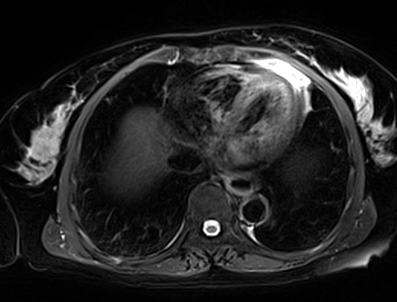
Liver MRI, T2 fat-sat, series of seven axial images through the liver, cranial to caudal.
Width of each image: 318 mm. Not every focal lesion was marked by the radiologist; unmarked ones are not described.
Image 1 of 7
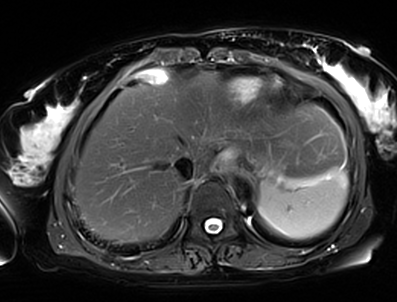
Image 2 of 7
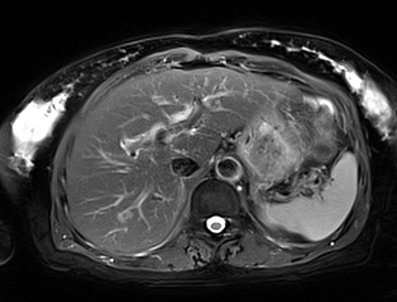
Image 3 of 7: A lesion of 14 mm in segment 6 has high signal on T2.
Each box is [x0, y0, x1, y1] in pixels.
The lesion lies within [118, 211, 132, 222].
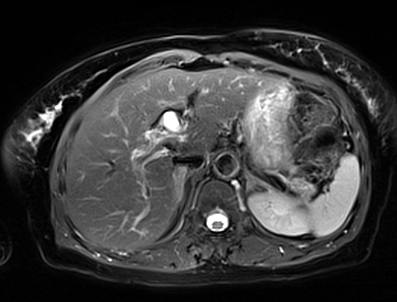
Image 4 of 7
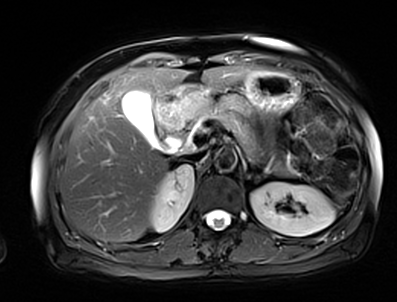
Image 5 of 7
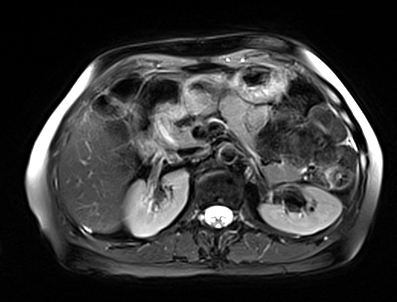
Image 6 of 7
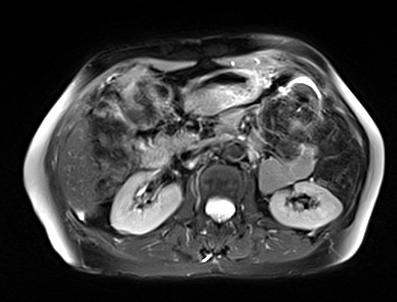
Image 7 of 7
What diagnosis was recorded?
One lesion marked on this exam: 14 mm segment 6 lesion, LR-M, biopsy-proven HCC. Single tumor, very early stage by the Barcelona criteria. Known cirrhosis. Background liver as recorded for the exam: no cirrhotic distortion.